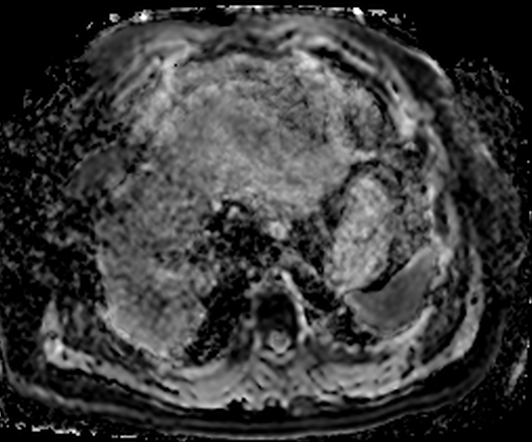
Liver MRI, apparent diffusion coefficient map, series of seven axial images through the liver, cranial to caudal.
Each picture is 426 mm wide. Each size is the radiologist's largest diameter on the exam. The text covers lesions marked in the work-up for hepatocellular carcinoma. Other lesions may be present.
Image 1 of 7
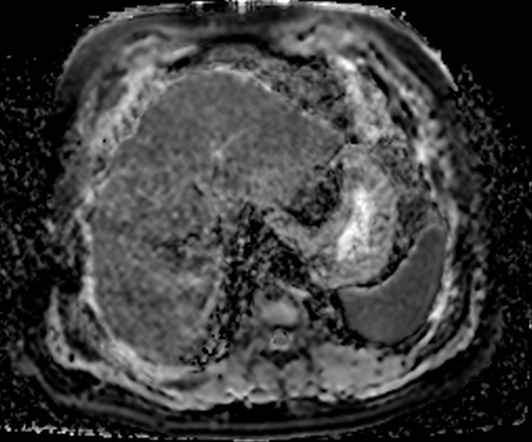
Image 2 of 7
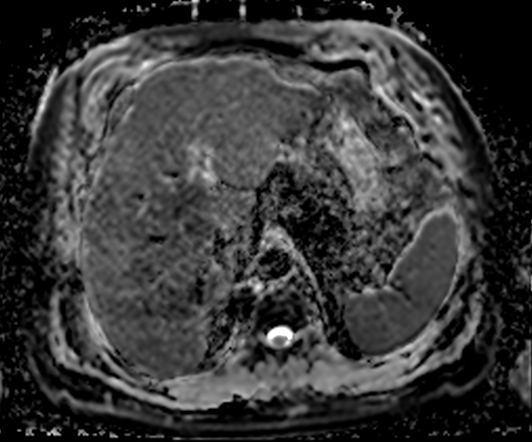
Image 3 of 7
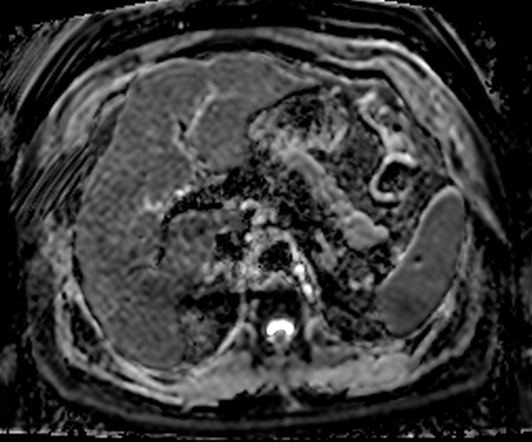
Image 4 of 7
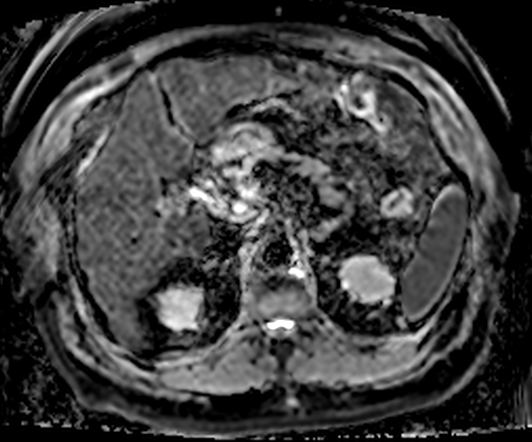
Image 5 of 7
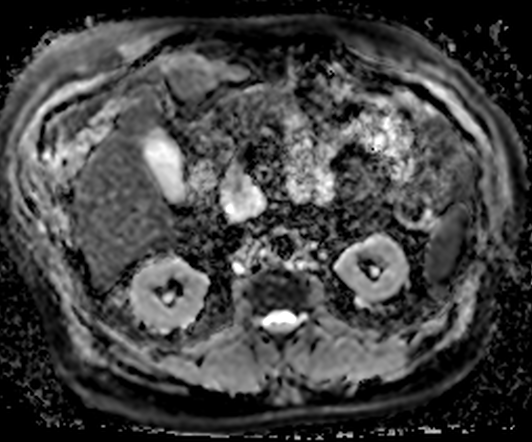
Image 6 of 7
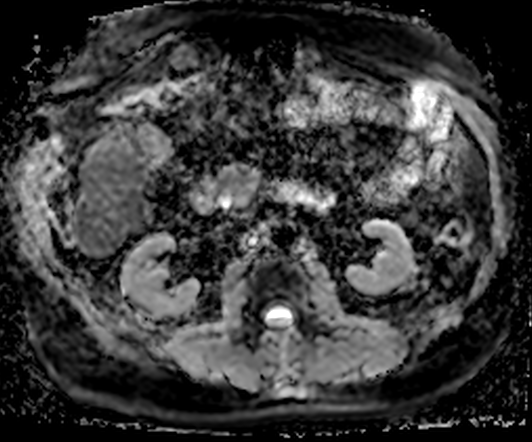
Image 7 of 7
IMPRESSION: No hepatocellular carcinoma was diagnosed in this patient. The liver is cirrhotic.